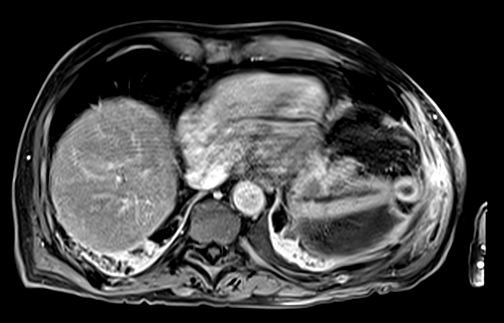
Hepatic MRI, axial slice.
T1 fat-sat after contrast, delayed phase.
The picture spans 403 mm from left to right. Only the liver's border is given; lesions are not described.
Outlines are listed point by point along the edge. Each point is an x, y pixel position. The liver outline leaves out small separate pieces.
Liver outline: 113,95 135,95 139,97 161,116 171,132 174,158 176,160 176,204 147,235 147,246 145,248 135,253 88,253 86,251 81,251 71,241 66,234 65,229 52,212 52,208 50,206 50,155 53,147 61,136 62,130 64,130 94,103 105,97 111,97.